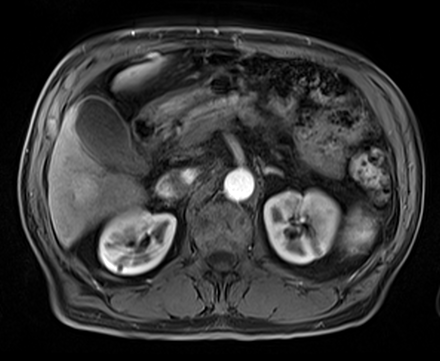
MRI abdomen, liver protocol, axial slice.
Fat-suppressed T1, arterial phase.
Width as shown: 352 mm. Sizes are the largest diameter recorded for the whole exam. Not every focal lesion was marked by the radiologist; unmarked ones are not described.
There is a 30 mm segment 5 lesion. It is hyperenhancing in the arterial phase.
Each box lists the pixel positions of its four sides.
Position of the lesion: left=74, top=178, right=98, bottom=209. Reading of the full exam: LR-5 (definitely HCC). Diagnosed as hepatocellular carcinoma on imaging.